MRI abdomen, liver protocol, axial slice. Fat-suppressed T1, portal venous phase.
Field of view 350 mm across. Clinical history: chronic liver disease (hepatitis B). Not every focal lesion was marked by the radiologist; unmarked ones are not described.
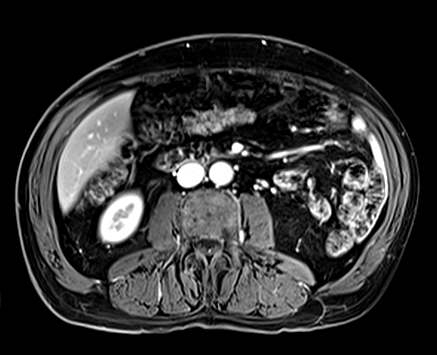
Summary: This patient had no HCC.
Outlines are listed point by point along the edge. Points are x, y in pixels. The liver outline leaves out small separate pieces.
The liver's border passes through 130,92 132,92 132,95 126,108 128,125 117,138 104,163 88,176 68,209 64,211 59,196 59,172 62,166 63,156 71,142 72,136 84,121 93,114 108,105 110,102.